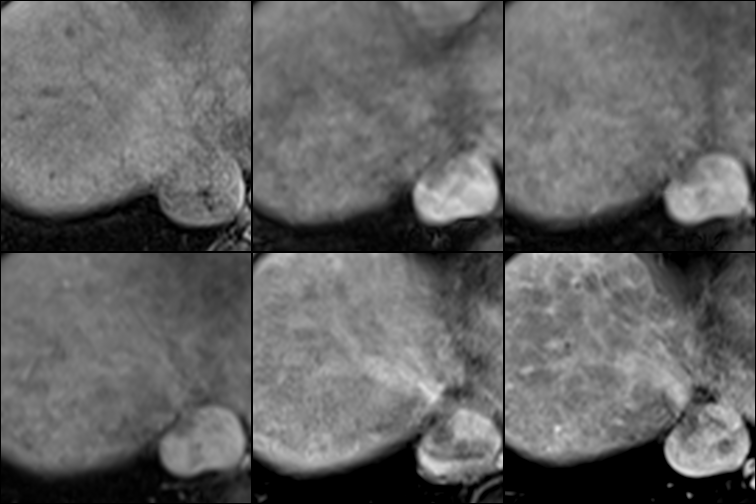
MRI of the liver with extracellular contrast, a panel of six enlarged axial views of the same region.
Tiles from left to right. Upper row: pre-contrast T1; first of three early post-contrast acquisitions; second of three early post-contrast acquisitions. Lower row: third of three early post-contrast acquisitions; portal venous phase; delayed phase.
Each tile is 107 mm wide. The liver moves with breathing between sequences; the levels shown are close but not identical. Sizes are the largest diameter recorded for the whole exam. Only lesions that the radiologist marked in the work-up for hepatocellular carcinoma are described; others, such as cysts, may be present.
Impression: No HCC was found on this exam. The liver is cirrhotic.